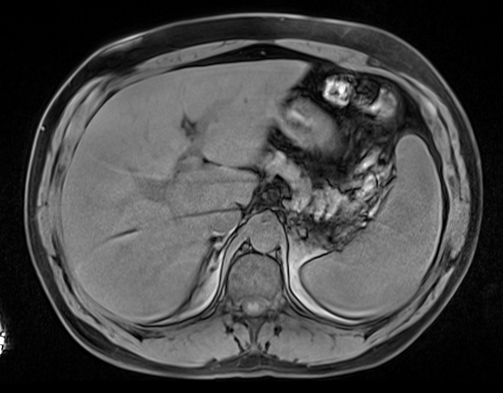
MRI abdomen, liver protocol, transverse image.
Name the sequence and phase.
Pre-contrast T1 with fat suppression.
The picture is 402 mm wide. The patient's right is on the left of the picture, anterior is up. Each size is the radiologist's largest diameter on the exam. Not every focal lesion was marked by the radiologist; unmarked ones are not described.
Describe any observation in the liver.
19 mm lesion in segment 7. It has nearly the same signal as the liver on pre-contrast T1. There is a lesion of 70 mm in segment 1. It has nearly the same signal as the liver on pre-contrast T1.
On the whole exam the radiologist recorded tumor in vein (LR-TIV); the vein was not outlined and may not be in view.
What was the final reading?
Whole exam. The lesion in segment 7: LR-5, biopsy-proven HCC. The lesion in segment 1: recorded as HCC.